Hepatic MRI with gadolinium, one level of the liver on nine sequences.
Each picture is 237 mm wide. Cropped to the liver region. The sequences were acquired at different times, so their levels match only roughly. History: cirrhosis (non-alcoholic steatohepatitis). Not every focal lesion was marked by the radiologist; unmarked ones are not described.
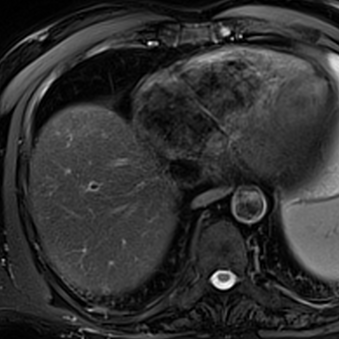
Image 1 of 9: T2 with fat suppression.
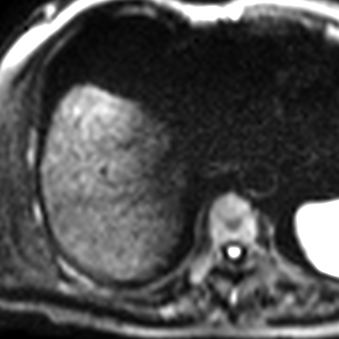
Image 2 of 9: Diffusion-weighted, high b-value, b800.
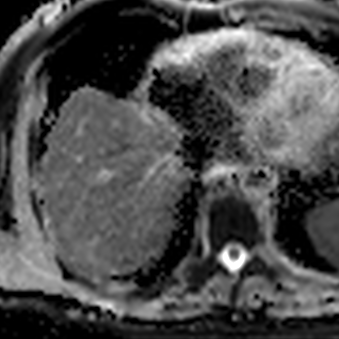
Image 3 of 9: ADC map.
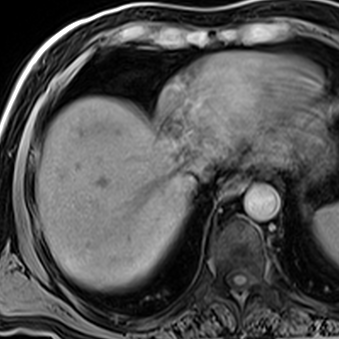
Image 4 of 9: Pre-contrast T1 with fat suppression.
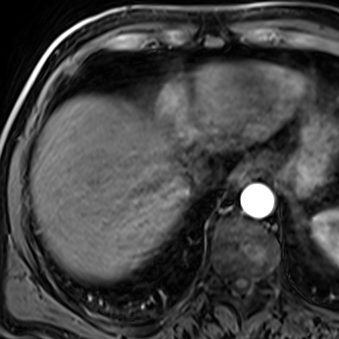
Image 5 of 9: Arterial phase, first of three in one breath-hold.
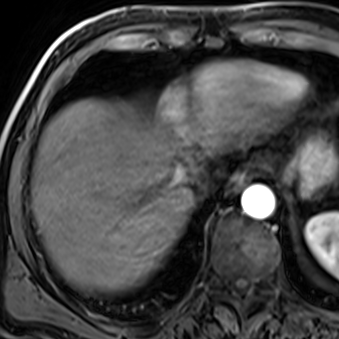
Image 6 of 9: Arterial phase, second of three in one breath-hold.
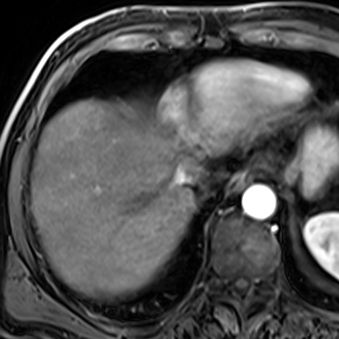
Image 7 of 9: Third of three arterial acquisitions.
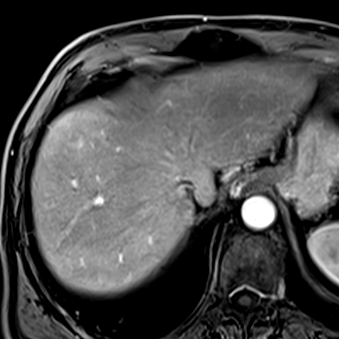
Image 8 of 9: Fat-suppressed T1, portal venous phase.
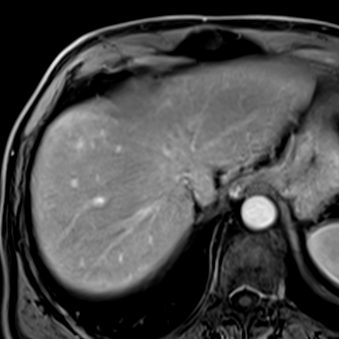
Image 9 of 9: Fat-suppressed T1, delayed phase.
Impression: No hepatocellular carcinoma was diagnosed in this patient.